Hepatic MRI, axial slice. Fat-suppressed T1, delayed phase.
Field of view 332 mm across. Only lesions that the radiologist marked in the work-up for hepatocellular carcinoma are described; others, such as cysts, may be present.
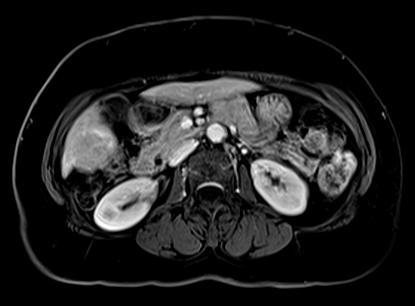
- Findings: Observation of 47 mm in segment 5. It is about isointense to the liver in the delayed phase and is bordered by an enhancing capsule. Washout in the delayed phase was recorded for this lesion and is subtle at most on this image.
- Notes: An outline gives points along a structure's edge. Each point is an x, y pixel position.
- Position: Outline of the observation: 99,127 107,129 111,133 114,142 113,151 95,169 83,169 77,165 72,156 71,146 74,139 81,133.
- Impression: On the whole exam it was read as LR-5, definitely HCC. Biopsy showed well differentiated hepatocellular carcinoma.